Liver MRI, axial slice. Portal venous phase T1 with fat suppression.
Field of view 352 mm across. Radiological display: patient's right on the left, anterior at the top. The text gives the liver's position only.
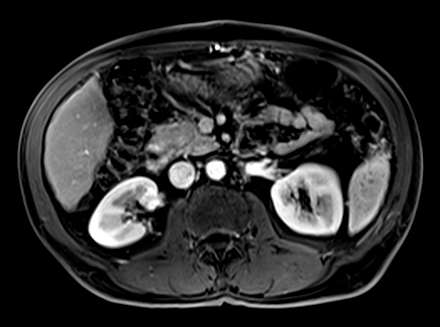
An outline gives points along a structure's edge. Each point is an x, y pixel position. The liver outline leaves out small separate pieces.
Liver outline: (96, 77) (110, 106) (112, 118) (110, 143) (105, 153) (96, 162) (95, 169) (86, 187) (73, 201) (73, 212) (66, 212) (57, 202) (54, 192) (50, 186) (49, 155) (47, 153) (47, 143) (45, 141) (45, 123) (47, 121) (47, 116) (52, 109).